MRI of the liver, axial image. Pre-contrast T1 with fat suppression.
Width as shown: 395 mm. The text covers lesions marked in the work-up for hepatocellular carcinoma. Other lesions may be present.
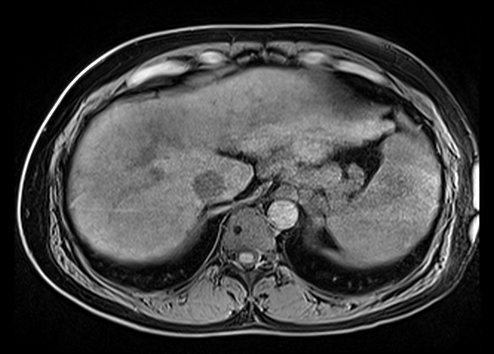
Reading: Lesion of 37 mm in segment II. It has nearly the same signal as the liver on pre-contrast T1.
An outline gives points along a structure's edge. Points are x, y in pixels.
Outline of the lesion: 315,129 324,129 327,132 331,142 330,153 324,159 320,160 304,159 295,150 295,141 304,132.
Summary: On the whole exam it was read as LI-RADS LR-5. HCC by imaging criteria.